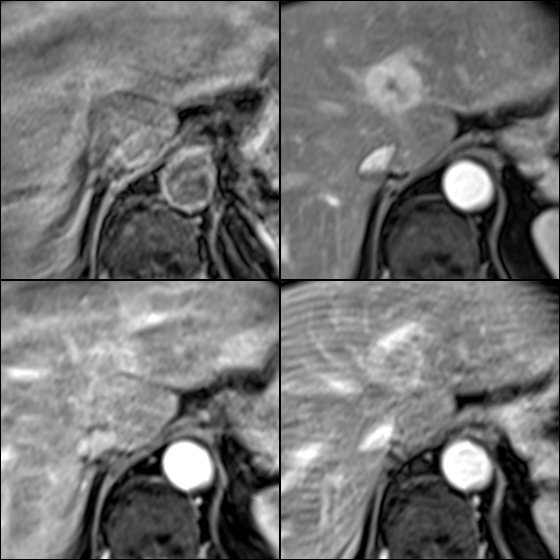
MRI of the liver with gadolinium, a panel of four enlarged axial views of the same region.
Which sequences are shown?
Top row, left to right: pre-contrast T1; arterial phase. Bottom row: portal venous phase; delayed phase.
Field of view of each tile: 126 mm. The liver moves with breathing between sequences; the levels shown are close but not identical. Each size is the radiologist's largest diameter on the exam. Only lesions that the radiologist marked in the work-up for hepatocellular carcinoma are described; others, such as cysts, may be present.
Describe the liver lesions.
There is a lesion in segments II and IV. It is slightly brighter than the liver on pre-contrast T1. It enhances more than the liver in the arterial phase. It is brighter than the liver in the portal venous phase. It is brighter than the liver in the delayed phase. The radiologist also recorded an enhancing capsule. Washout was recorded for this lesion but is not obvious on these views.
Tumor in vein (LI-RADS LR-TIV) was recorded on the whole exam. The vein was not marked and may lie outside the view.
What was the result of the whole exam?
Lesion in segments II and IV. Biopsy showed well differentiated hepatocellular carcinoma.